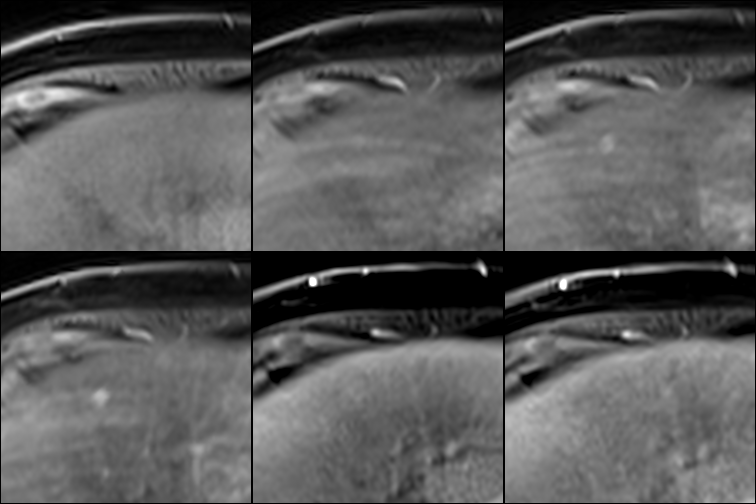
MRI abdomen, liver protocol with an extracellular gadolinium agent, a panel of six enlarged axial views of the same region.
Top row, left to right: pre-contrast T1; first of three arterial acquisitions; arterial phase, second of three in one breath-hold. Bottom row: third of three arterial acquisitions; portal venous phase; delayed phase.
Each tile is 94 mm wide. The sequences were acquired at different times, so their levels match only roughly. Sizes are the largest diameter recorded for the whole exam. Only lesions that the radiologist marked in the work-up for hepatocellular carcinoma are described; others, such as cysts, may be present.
FINDINGS: There is a lesion of 9 mm in segment 4. It is hyperenhancing in the arterial phase. It has nearly the same signal as the liver in the portal venous phase and shows no capsule. It is not visible on pre-contrast T1 or in the delayed phase. The radiologist also recorded washout in the portal venous phase, which is at most subtle on these views.
Summary: 9 mm segment 4 lesion. LR-4 (probably HCC). Recorded as a presumed dysplastic nodule; not diagnosed as HCC.